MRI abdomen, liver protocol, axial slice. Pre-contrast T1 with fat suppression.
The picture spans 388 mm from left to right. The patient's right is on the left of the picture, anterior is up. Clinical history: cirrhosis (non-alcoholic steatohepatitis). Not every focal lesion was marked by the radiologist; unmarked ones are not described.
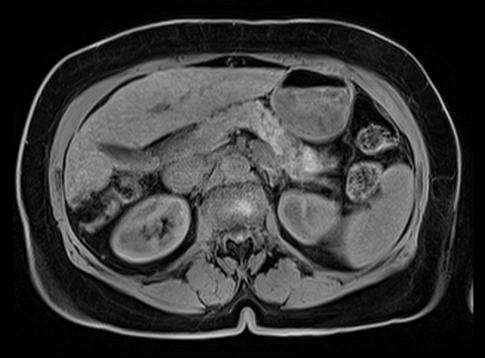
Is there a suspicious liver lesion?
There is a 30 mm lesion in segment 5. It has nearly the same signal as the liver on pre-contrast T1.
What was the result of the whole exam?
On the whole exam it was read as LR-5, definitely HCC. Tissue diagnosis: well differentiated HCC.